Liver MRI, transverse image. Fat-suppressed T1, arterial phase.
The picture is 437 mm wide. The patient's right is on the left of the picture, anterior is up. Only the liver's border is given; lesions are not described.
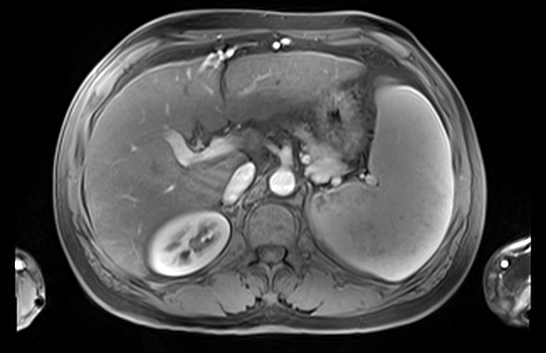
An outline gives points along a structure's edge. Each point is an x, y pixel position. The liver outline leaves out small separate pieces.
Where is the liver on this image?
Liver outline: 282,54 321,54 328,57 336,57 344,62 356,62 363,67 364,71 362,76 346,85 342,91 334,95 332,98 310,103 268,125 256,140 253,148 254,156 256,158 253,180 239,197 231,204 227,204 216,212 192,214 190,216 175,217 167,221 163,221 155,228 152,235 152,241 150,243 149,254 147,257 148,273 146,275 135,275 124,269 118,261 113,258 111,252 98,238 89,224 89,219 86,214 86,156 91,146 92,128 101,115 104,106 127,82 155,62 163,59 168,59 170,57 271,57 280,56.